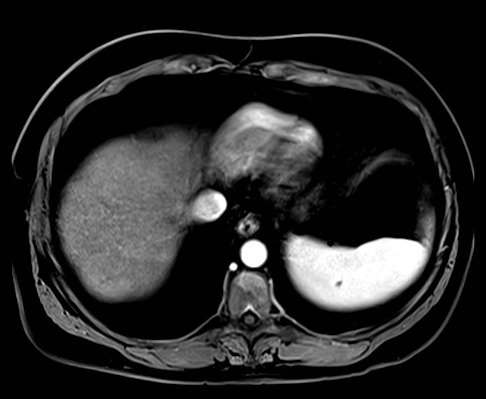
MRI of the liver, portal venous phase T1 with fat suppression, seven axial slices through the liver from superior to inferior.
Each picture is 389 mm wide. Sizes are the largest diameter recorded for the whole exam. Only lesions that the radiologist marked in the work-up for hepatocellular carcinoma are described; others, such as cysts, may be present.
Image 1
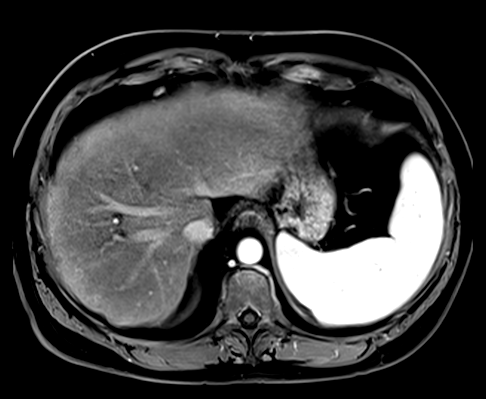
Image 2
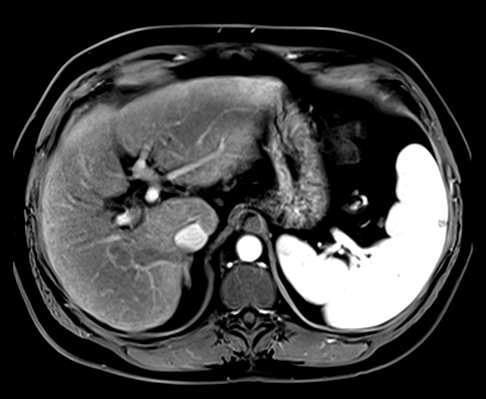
Image 3: A nodule of 29 mm in segment VII shows washout in the portal venous phase and is bordered by an enhancing capsule.
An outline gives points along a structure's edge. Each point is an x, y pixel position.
The outline of the nodule in segment VII runs through (112, 242) (122, 242) (129, 246) (132, 256) (128, 266) (117, 266) (111, 260) (106, 248).
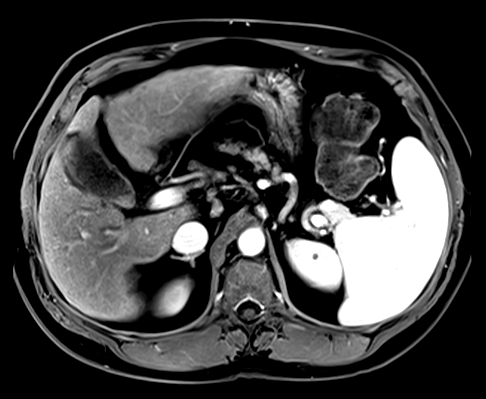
Image 4
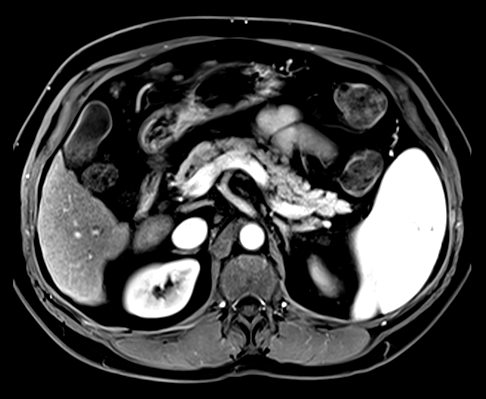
Image 5
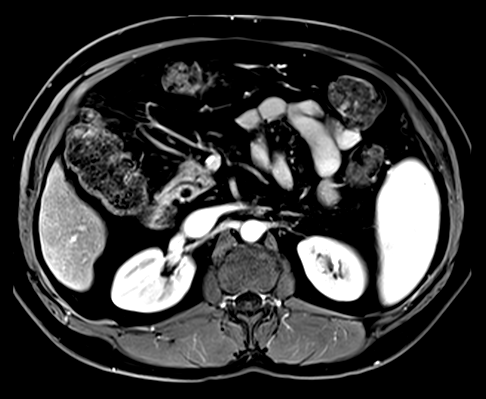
Image 6
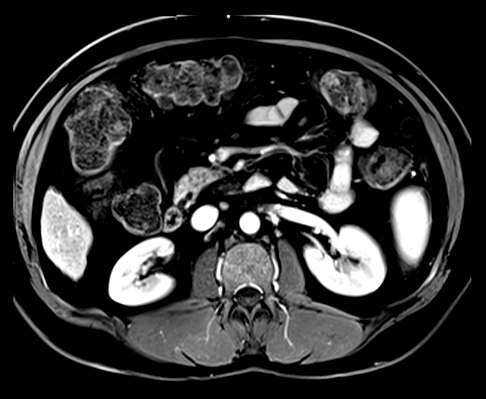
Image 7
Description: The nodule of 14 mm in segment VIII has no correlate in the portal venous phase.
Conclusion: Two lesions marked on this exam: nodule of 14 mm in segment VIII, LR-4, presumed dysplastic nodule; 29 mm nodule in segment VII, LR-5, HCC by imaging. Multiple tumors, early stage by the Barcelona criteria. Known cirrhosis. Background liver as recorded for the exam: moderate cirrhotic distortion and a nodular contour.